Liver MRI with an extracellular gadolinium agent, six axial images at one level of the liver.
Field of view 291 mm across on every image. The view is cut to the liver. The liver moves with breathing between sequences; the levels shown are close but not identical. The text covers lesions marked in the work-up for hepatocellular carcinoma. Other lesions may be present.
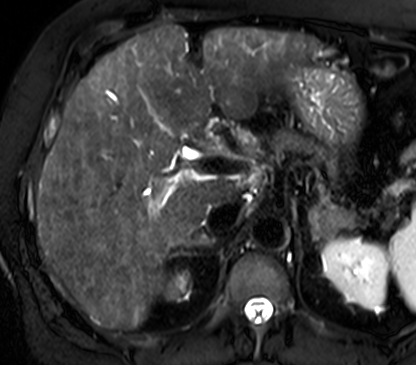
1. Fat-suppressed T2. The lesion of 17 mm in segment 6 has no correlate on T2.
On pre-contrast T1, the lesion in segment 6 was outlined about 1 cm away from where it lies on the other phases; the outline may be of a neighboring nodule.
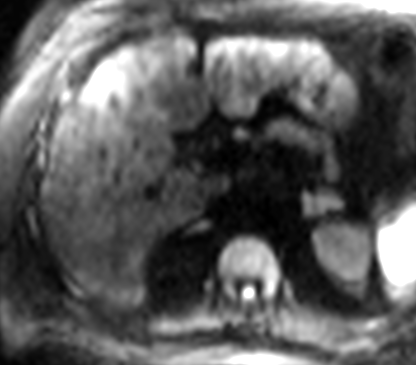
2. Diffusion-weighted, high b-value, b800. The lesion in segment 6 has no correlate on high b-value diffusion.
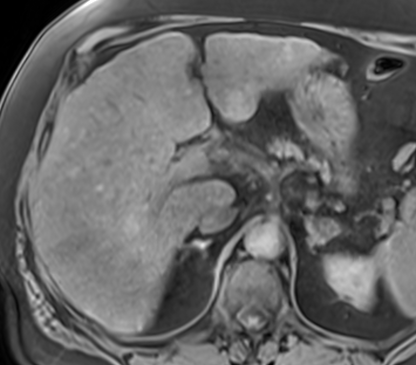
3. Unenhanced T1 fat-sat. The lesion in segment 6 is brighter than the liver on pre-contrast T1.
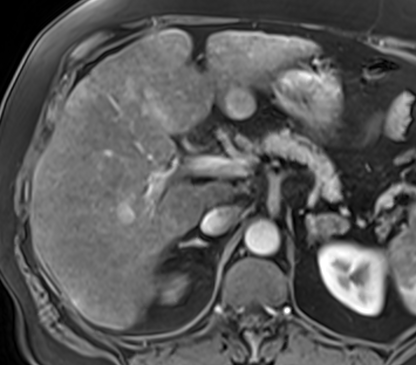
4. Arterial phase T1 with fat suppression. The lesion in segment 6 is hyperenhancing in the arterial phase.
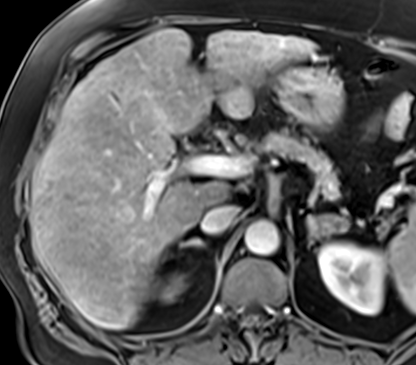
5. T1 fat-sat after contrast, portal venous phase. The lesion in segment 6 is about isointense to the liver in the portal venous phase.
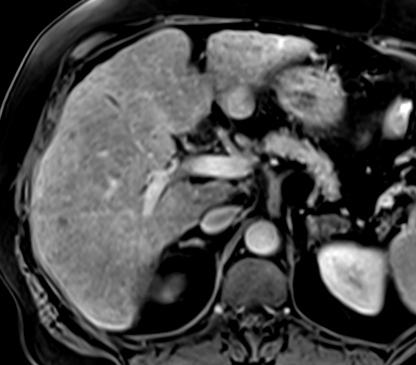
6. Delayed phase T1 with fat suppression. The lesion in segment 6 has nearly the same signal as the liver in the delayed phase and has an enhancing capsule.
The radiologist also recorded washout, which is at most subtle on these images. LR-5, definitely HCC. HCC by imaging criteria. Another marked finding is a lesion of 25 mm in segment 3 (LR-5, HCC by imaging).